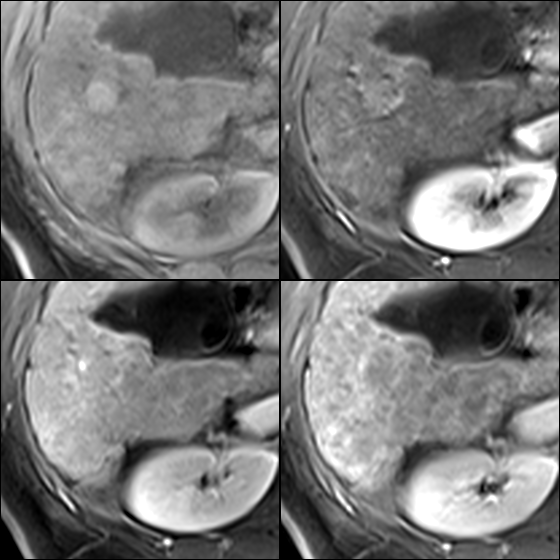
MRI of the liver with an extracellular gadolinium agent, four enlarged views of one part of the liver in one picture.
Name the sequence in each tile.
Tiles from left to right. Upper row: pre-contrast T1; arterial phase. Lower row: portal venous phase; delayed phase.
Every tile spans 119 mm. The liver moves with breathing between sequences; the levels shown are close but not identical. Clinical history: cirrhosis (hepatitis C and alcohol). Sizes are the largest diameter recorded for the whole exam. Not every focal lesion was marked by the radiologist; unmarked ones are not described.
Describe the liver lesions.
A 16 mm lesion in segment V is seen. It is hyperintense on pre-contrast T1. It is hyperintense in the arterial phase. It is not visible in the portal venous phase or in the delayed phase.
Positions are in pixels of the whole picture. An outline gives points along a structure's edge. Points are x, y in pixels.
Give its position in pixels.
On the arterial phase tile, the outline of the lesion runs through 378,82 388,82 394,88 392,107 383,113 377,113 366,105 369,88. On the pre-contrast T1 tile, the outline of the lesion runs through 91,83 103,83 116,96 116,105 107,114 88,108.
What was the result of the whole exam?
16 mm lesion in segment V. Major LI-RADS features recorded: arterial phase hyperenhancement. LI-RADS category LR-3 (intermediate probability of malignancy). The radiologist's working diagnosis was a dysplastic nodule.